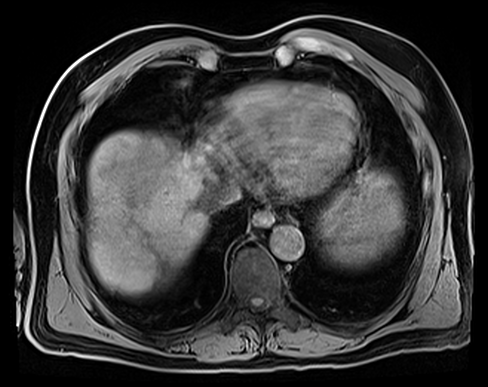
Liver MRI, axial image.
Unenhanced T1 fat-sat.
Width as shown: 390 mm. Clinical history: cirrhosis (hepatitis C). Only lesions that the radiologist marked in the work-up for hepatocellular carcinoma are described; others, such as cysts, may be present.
Description: A 7.0 cm observation in segment VIII is seen. It is darker than the liver on pre-contrast T1.
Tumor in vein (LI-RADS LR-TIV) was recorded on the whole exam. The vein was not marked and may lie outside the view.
Conclusion: Recorded as hepatocellular carcinoma.